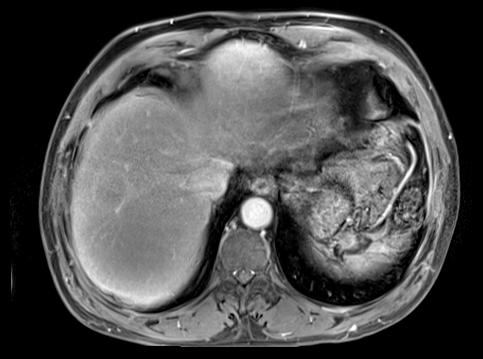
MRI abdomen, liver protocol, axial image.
Delayed phase T1 with fat suppression.
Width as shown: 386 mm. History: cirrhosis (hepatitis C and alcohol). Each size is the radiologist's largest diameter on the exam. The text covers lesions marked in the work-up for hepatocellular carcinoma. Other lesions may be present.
A 37 mm lesion in segment 8 is seen. It is partly darker than the liver in the delayed phase (subtle washout) and has an enhancing capsule. Reading of the full exam: LI-RADS LR-5. Biopsy showed moderately differentiated hepatocellular carcinoma.